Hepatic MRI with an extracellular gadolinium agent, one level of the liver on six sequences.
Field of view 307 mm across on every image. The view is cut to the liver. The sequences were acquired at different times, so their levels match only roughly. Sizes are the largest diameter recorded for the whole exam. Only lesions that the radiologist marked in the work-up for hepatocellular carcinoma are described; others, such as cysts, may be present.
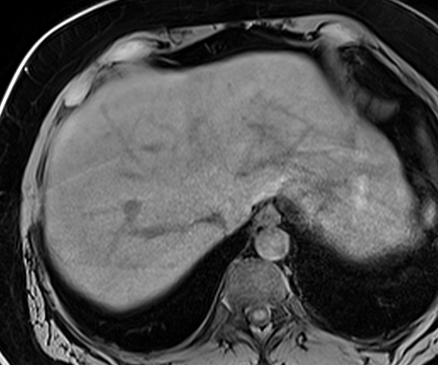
1. Pre-contrast T1 with fat suppression.
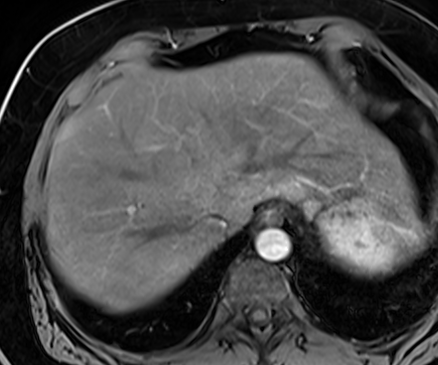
2. T1 fat-sat after contrast, arterial phase.
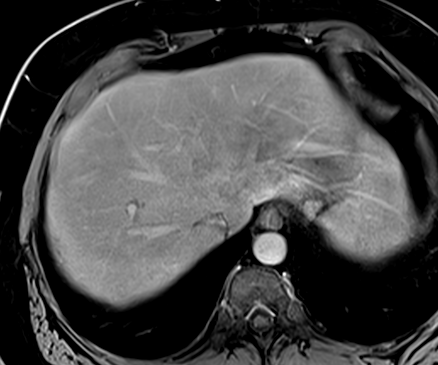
3. Fat-suppressed T1, portal venous phase.
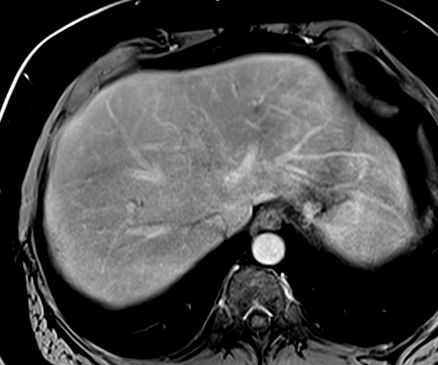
4. Fat-suppressed T1, delayed phase.
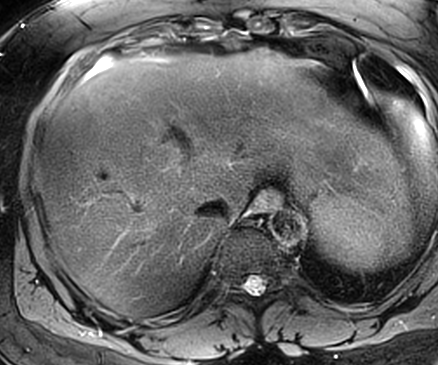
5. Fat-suppressed T2.
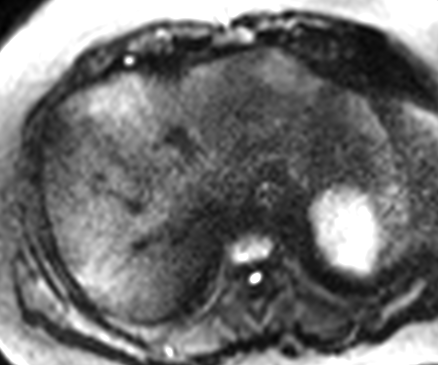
6. DWI at high b-value (b = 800 s/mm²).
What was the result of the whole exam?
No hepatocellular carcinoma was diagnosed in this patient. Known cirrhosis.